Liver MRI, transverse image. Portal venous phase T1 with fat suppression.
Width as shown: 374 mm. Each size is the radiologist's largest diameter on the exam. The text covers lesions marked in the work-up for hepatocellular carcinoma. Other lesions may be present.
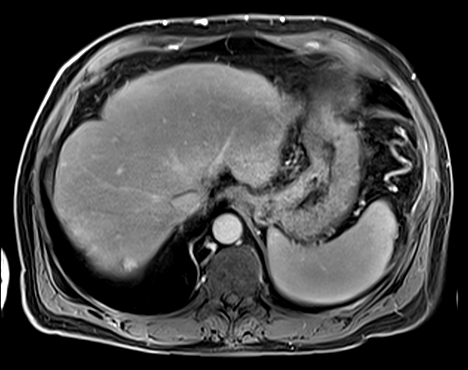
Description: This image shows a 1.5 cm segment VII lesion. It stays brighter than the liver in the portal venous phase (no washout) and has no enhancing capsule.
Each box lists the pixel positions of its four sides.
Position of the lesion: left=121, top=256, right=137, bottom=270.
IMPRESSION: On the whole exam it was read as LI-RADS LR-2. Recorded as a hemangioma.